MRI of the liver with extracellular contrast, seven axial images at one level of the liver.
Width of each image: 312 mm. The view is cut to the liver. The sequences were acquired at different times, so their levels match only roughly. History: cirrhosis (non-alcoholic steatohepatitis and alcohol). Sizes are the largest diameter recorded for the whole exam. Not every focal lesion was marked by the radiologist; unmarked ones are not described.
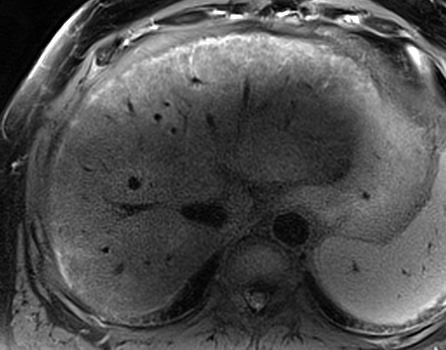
Image 1 of 7: T2 with fat suppression. The 18 mm lesion in segment V cannot be told from the liver on T2.
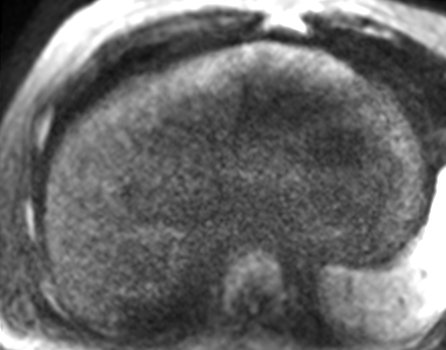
Image 2 of 7: Diffusion-weighted, high b-value, b800. The lesion cannot be told from the liver on high b-value diffusion.
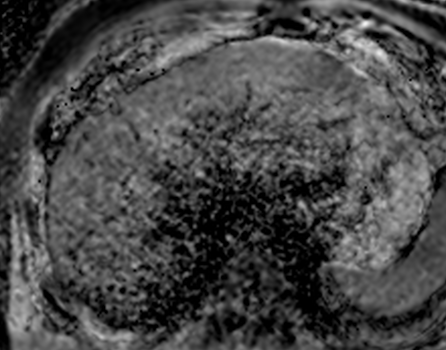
Image 3 of 7: ADC map. The lesion is not visible on the ADC map.
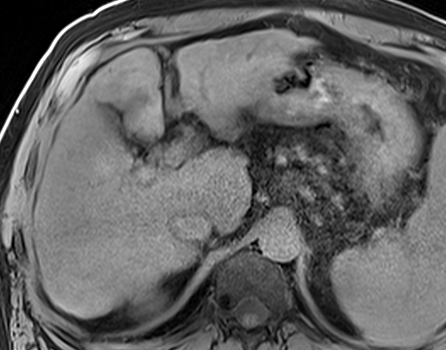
Image 4 of 7: Fat-suppressed T1 before contrast. The lesion has high signal on pre-contrast T1.
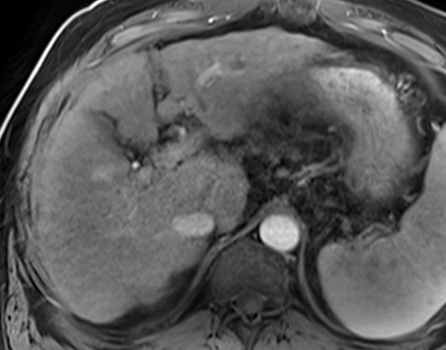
Image 5 of 7: T1 fat-sat after contrast, arterial phase. The lesion is hyperintense in the arterial phase.
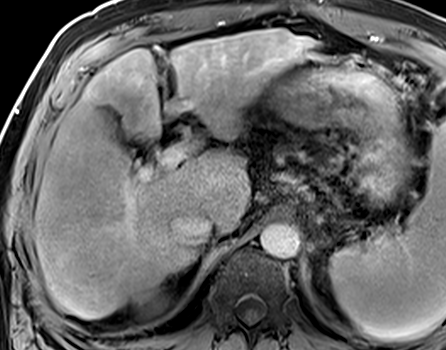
Image 6 of 7: T1 fat-sat after contrast, portal venous phase. The lesion has no correlate in the portal venous phase.
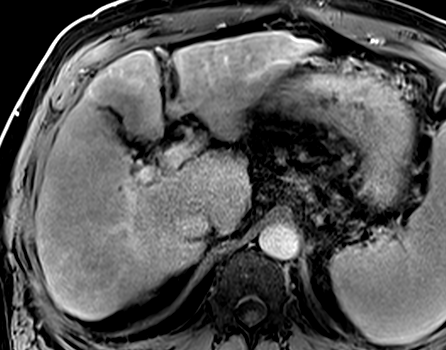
Image 7 of 7: Fat-suppressed T1, delayed phase. The lesion has no correlate in the delayed phase.
Reading: There is no restricted diffusion.
Summary: 18 mm lesion in segment V. Major LI-RADS features recorded: arterial phase hyperenhancement. LR-3 (intermediate probability of malignancy). Tissue diagnosis: well differentiated HCC.